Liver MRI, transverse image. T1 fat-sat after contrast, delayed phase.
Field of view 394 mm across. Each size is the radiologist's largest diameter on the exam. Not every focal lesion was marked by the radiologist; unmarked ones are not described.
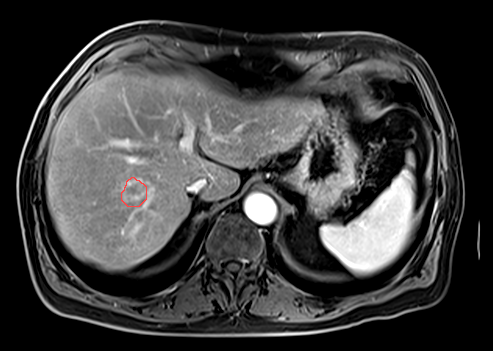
Findings: This image shows a lesion of 30 mm in segment VII. It is about isointense to the liver in the delayed phase and is bordered by an enhancing capsule. It is cut away from its widest part here. Washout in the delayed phase was recorded for this lesion and is subtle at most on this image.
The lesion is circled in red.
Conclusion: With all sequences, the radiologist's category is LR-5, definitely HCC. Tissue diagnosis: poorly differentiated HCC.